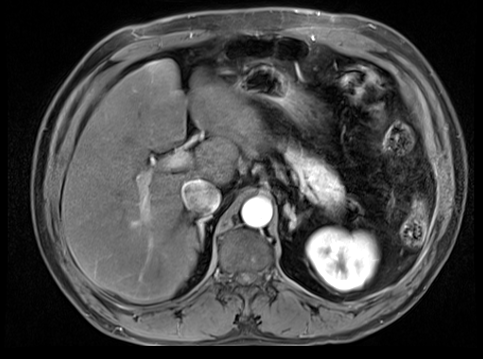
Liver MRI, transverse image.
Fat-suppressed T1, arterial phase.
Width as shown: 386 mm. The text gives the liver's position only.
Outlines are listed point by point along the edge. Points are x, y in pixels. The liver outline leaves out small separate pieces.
The liver's border passes through 167,61 174,71 174,85 180,91 183,99 184,124 181,138 156,156 156,168 159,171 175,172 184,169 190,163 193,153 217,136 212,129 200,123 193,110 192,96 201,81 225,90 242,105 249,108 254,115 257,135 255,143 241,142 237,145 230,168 225,174 221,176 190,174 177,185 178,203 188,217 186,225 192,234 192,259 184,277 167,295 157,299 140,300 104,285 81,262 72,244 66,224 67,179 84,133 116,89 137,71.